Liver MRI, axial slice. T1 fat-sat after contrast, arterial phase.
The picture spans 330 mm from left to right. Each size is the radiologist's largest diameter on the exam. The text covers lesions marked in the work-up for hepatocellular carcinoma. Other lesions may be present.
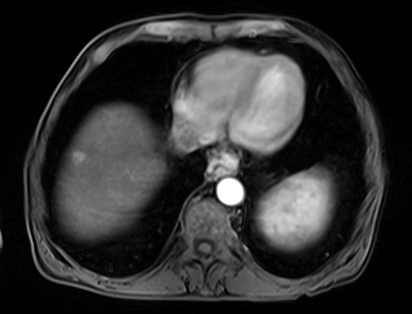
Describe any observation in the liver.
12 mm segment VII lesion. It shows arterial phase hyperenhancement.
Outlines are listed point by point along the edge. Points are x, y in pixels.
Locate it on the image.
The outline of the lesion runs through (78, 151) (82, 152) (85, 156) (81, 162) (75, 163) (73, 161) (73, 155).